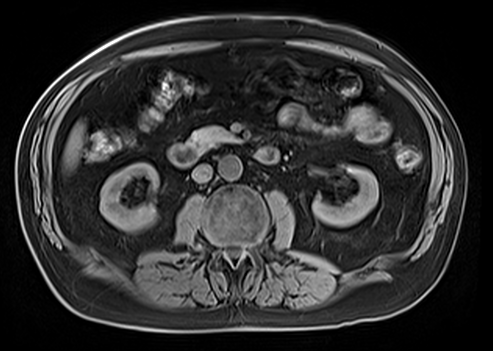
MRI of the liver, axial image.
Unenhanced T1 fat-sat.
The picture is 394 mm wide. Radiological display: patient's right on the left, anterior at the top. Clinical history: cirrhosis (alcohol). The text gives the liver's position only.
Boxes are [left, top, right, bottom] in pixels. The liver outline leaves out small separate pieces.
Bounding box of the liver: [63, 124, 84, 168].